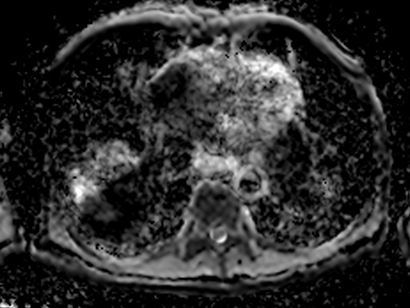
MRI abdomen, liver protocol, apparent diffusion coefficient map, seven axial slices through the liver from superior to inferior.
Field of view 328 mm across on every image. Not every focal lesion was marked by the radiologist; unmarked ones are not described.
Image 1
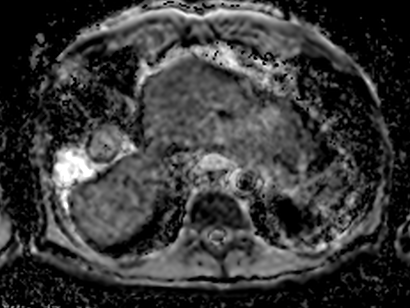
Image 2
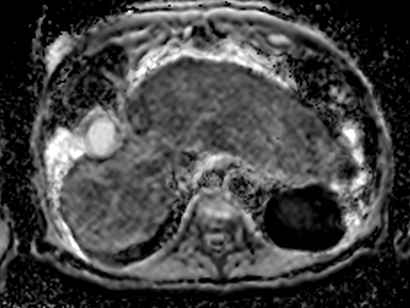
Image 3
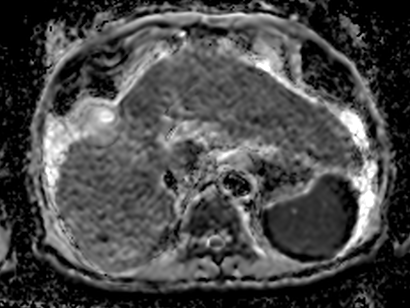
Image 4: A 13 mm segment VII nodule is dark on the ADC map.
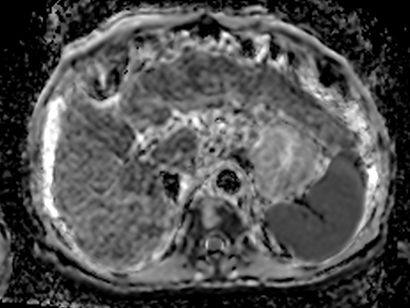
Image 5
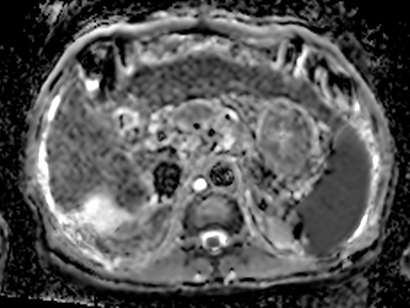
Image 6
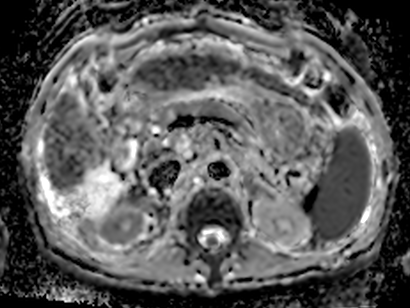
Image 7
Marked on the whole exam (one): 13 mm nodule in segment VII, LR-5, biopsy-proven HCC. Recorded pattern: single tumor; Barcelona criteria: very early stage. Known cirrhosis. The radiologist recorded extensive cirrhotic distortion, a nodular contour and varices as a sign of portal hypertension.